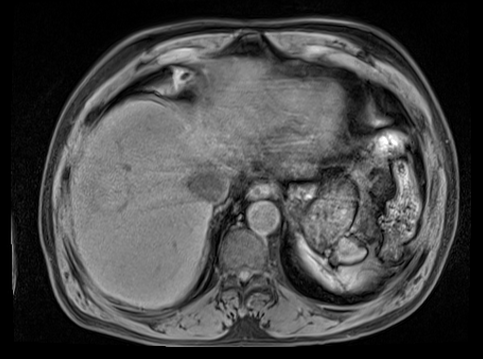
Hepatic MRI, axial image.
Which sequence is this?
Fat-suppressed T1 before contrast.
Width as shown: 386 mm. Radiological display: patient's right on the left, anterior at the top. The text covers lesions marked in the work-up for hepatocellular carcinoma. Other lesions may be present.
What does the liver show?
37 mm segment 8 lesion. It is about isointense to the liver on pre-contrast T1.
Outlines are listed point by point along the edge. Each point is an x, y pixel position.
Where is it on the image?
Outline of the lesion: 113,173 121,174 123,178 125,199 122,205 119,206 116,210 106,212 99,208 96,204 96,191 100,177.
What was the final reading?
With all sequences, the radiologist's category is LI-RADS LR-5. Biopsy: moderately differentiated hepatocellular carcinoma.